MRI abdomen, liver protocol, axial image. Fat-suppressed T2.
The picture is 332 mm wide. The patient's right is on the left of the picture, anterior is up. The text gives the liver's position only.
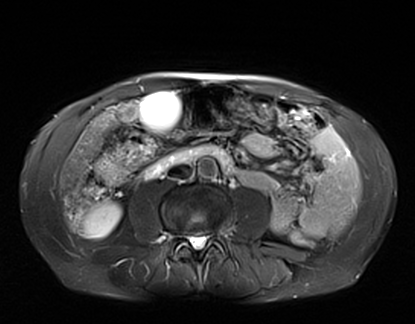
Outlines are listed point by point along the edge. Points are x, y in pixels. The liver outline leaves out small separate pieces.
Liver outline: 129,108 132,108 133,110 131,116 128,119 122,120 115,125 108,134 105,134 105,138 99,148 85,160 76,180 72,184 65,186 62,183 62,175 65,166 95,122 111,112.